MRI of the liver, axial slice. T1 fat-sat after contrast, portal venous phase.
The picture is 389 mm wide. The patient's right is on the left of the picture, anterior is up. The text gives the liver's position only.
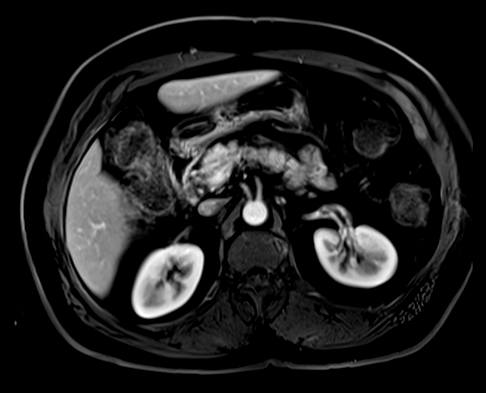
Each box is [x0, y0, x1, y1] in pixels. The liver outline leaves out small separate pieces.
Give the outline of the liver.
Bounding box of the liver: [66, 141, 128, 298]. A separate part of the liver in this plane: [157, 71, 273, 109].